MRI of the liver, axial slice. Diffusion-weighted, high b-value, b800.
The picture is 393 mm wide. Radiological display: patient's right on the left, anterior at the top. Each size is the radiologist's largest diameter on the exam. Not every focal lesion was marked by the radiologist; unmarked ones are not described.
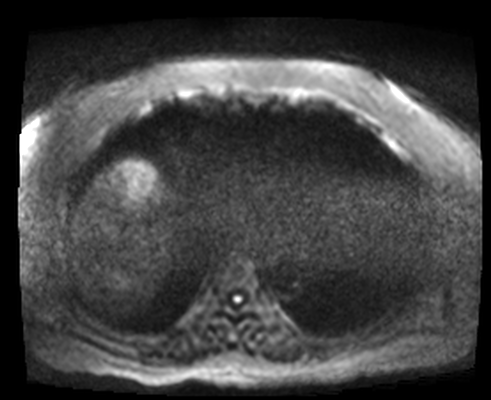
Description: 57 mm segment 8 lesion. It is brighter than the liver on high b-value diffusion.
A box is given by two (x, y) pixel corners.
Position of the lesion: (96, 159)-(157, 202).
Conclusion: With all sequences, the radiologist's category is LI-RADS LR-5. Diagnosed as hepatocellular carcinoma on imaging.